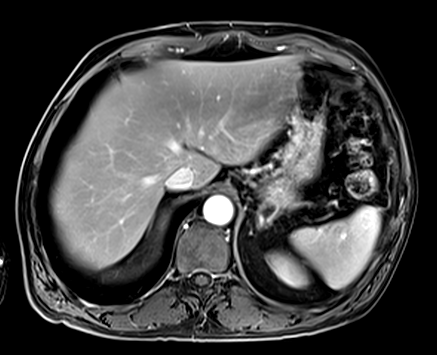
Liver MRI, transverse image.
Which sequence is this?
Fat-suppressed T1, portal venous phase.
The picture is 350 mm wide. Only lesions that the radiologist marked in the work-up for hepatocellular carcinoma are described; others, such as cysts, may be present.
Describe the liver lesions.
This patient had no HCC. Chronic liver disease without cirrhosis.
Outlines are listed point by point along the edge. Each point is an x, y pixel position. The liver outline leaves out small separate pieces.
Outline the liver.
Liver outline: 285,57 295,60 294,90 282,112 282,116 278,124 254,154 240,162 226,162 207,148 187,142 183,145 183,148 186,151 210,161 217,168 215,174 210,177 208,181 199,187 194,188 194,166 189,164 179,166 163,179 153,206 150,209 138,236 123,254 98,266 84,266 76,262 69,255 63,241 62,231 60,229 56,213 56,181 62,169 63,162 75,139 92,113 100,97 117,75 133,74 135,72 145,71 151,66 163,65 165,63 168,65 235,66 266,63 273,60 283,59.